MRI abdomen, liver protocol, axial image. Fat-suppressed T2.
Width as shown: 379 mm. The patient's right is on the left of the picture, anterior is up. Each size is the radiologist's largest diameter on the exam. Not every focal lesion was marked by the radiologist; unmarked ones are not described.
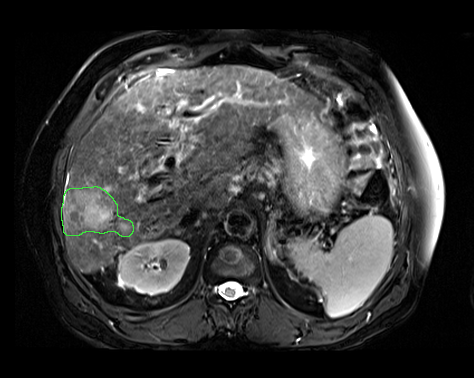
Reading: There is an observation of 63 mm in segments 5, 6, 7 and 8. It has high signal on T2.
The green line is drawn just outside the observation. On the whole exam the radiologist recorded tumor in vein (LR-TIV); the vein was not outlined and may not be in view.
Impression: Tissue diagnosis: HCC.